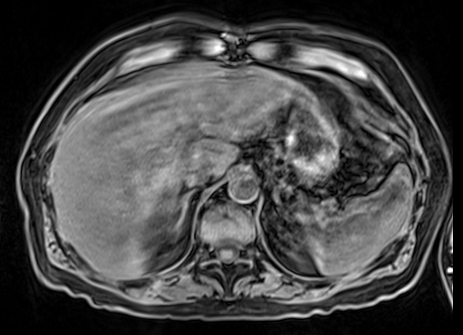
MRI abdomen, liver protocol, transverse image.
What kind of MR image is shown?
Unenhanced T1 fat-sat.
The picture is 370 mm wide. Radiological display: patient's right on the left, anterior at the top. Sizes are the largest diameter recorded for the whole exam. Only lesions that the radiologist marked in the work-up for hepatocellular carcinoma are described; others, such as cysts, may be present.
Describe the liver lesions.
Observation in segments 2 and 4. It is about isointense to the liver on pre-contrast T1.
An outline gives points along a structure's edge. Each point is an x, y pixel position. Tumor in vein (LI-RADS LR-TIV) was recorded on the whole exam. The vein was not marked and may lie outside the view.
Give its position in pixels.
Outline of the observation: (207, 115) (212, 115) (219, 121) (225, 130) (225, 137) (218, 141) (208, 154) (200, 155) (194, 149) (188, 146) (183, 139) (191, 125).